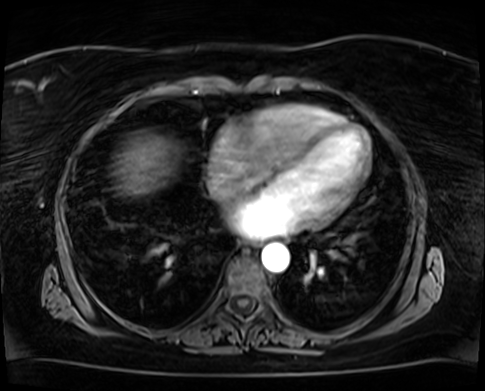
MRI of the liver, arterial phase T1 with fat suppression, seven axial slices through the liver from superior to inferior.
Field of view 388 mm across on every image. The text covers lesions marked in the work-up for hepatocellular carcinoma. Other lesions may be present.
1.
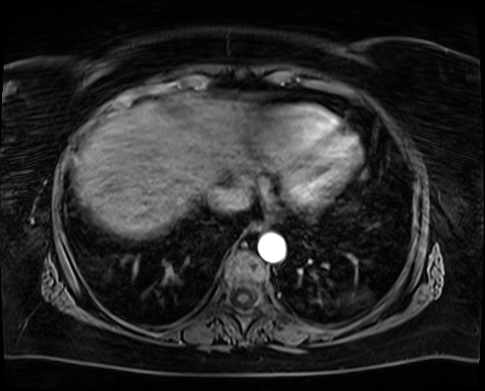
2.
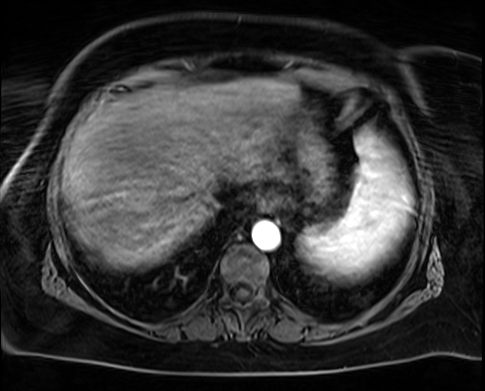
3.
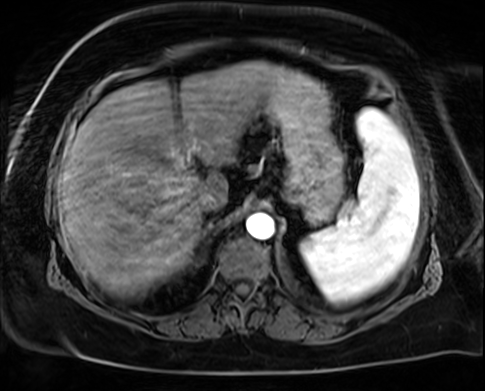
4.
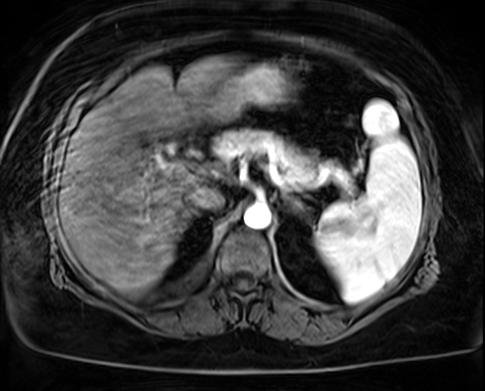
5.
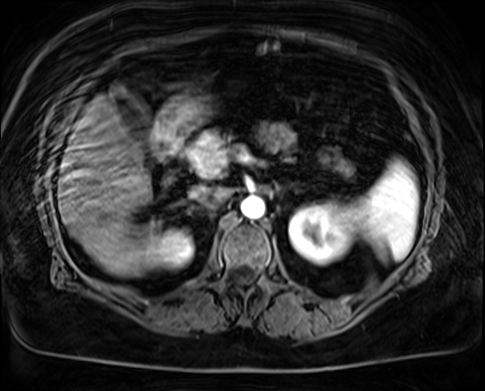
6.
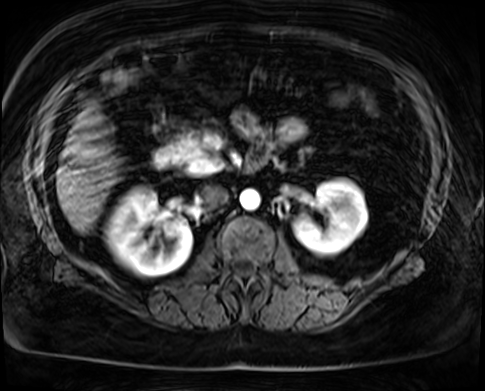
7.
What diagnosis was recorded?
This patient had no HCC. Known cirrhosis.